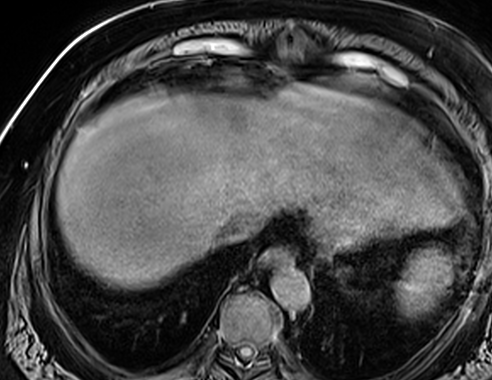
MRI of the liver with gadolinium, one level of the liver on four sequences.
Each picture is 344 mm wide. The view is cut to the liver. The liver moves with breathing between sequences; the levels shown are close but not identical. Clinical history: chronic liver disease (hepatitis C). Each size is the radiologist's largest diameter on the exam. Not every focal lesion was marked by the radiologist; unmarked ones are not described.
(1/4) Unenhanced T1 fat-sat.
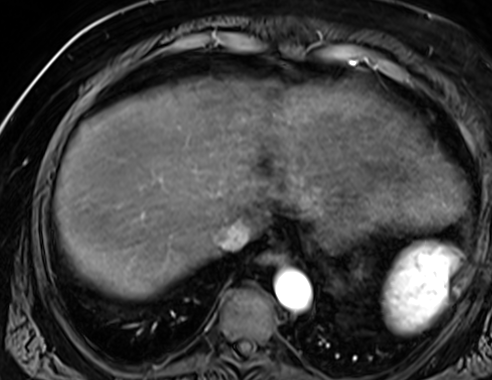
(2/4) Arterial phase T1 with fat suppression.
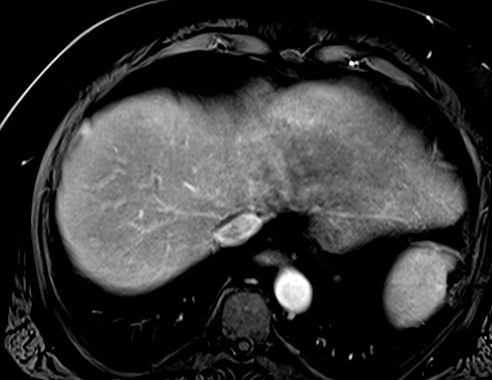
(3/4) Fat-suppressed T1, portal venous phase.
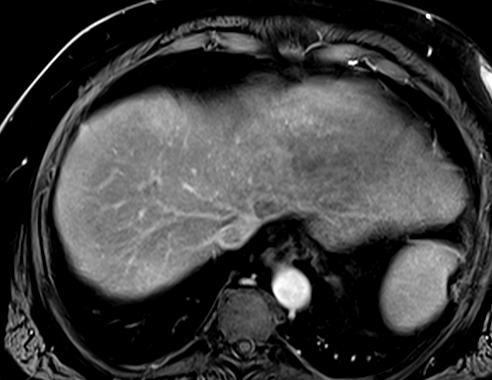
(4/4) T1 fat-sat after contrast, delayed phase.
This patient had no HCC.